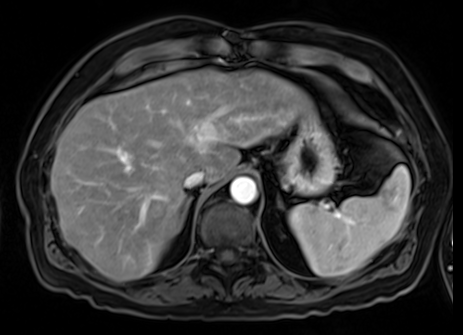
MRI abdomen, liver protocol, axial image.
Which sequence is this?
T1 fat-sat after contrast, arterial phase.
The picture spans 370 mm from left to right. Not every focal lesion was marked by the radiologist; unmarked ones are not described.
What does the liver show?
A nodule in segments 2 and 4 is seen. It shows arterial phase hyperenhancement.
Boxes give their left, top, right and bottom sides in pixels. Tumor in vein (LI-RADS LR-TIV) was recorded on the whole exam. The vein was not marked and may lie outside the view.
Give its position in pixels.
Position of the nodule: left=181, top=114, right=227, bottom=160.